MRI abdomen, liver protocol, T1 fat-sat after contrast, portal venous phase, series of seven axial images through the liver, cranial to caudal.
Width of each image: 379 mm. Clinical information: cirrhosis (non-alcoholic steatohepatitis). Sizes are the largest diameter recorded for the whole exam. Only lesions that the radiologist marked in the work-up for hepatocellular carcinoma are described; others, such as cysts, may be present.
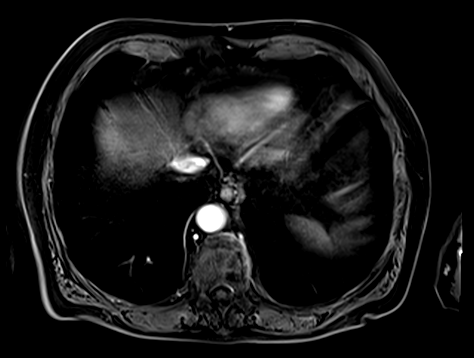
Image 1
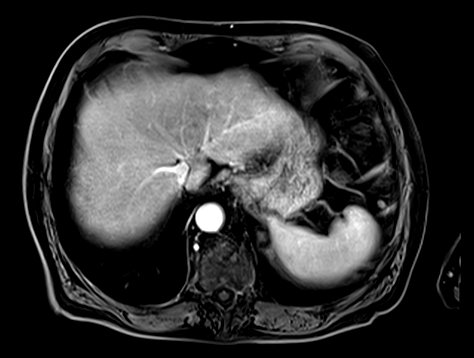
Image 2
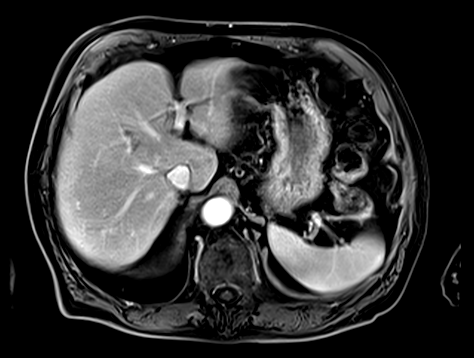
Image 3
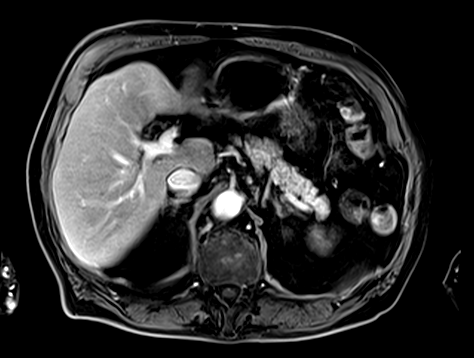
Image 4
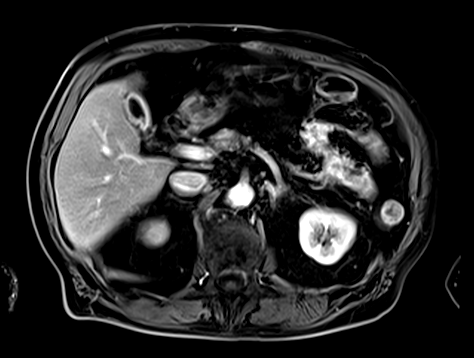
Image 5
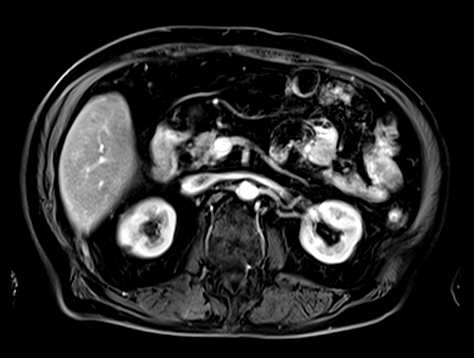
Image 6
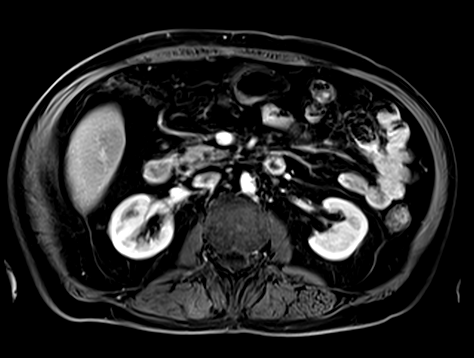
Image 7
Summary: No HCC was found on this exam.